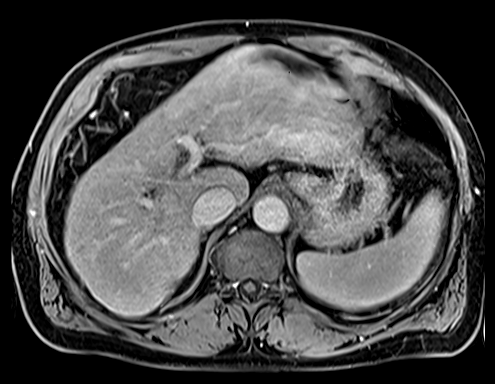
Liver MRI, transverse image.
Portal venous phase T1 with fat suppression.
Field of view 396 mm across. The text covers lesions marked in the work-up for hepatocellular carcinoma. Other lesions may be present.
Reading: There is a 21 mm lesion in segment 6. It is about isointense to the liver in the portal venous phase. The radiologist also recorded washout in the portal venous phase, which is at most subtle on this image.